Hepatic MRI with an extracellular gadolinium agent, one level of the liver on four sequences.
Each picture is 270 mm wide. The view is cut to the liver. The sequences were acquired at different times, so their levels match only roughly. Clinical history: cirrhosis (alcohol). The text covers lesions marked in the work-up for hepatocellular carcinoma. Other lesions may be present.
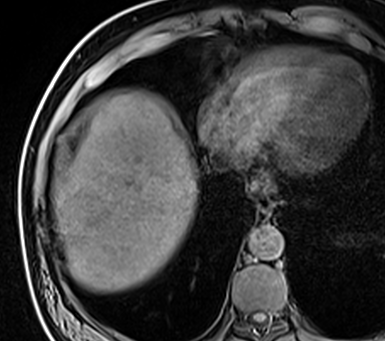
(1/4) Unenhanced T1 fat-sat. A lesion of 13 mm in segment VII is darker than the liver on pre-contrast T1.
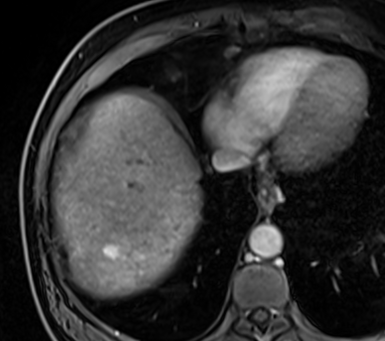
(2/4) T1 fat-sat after contrast, arterial phase. The lesion shows arterial phase hyperenhancement.
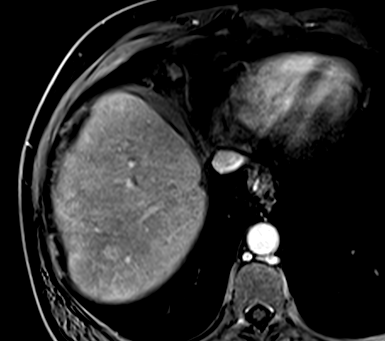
(3/4) Fat-suppressed T1, portal venous phase. The lesion remains hyperintense to the liver in the portal venous phase without washout and has no enhancing capsule.
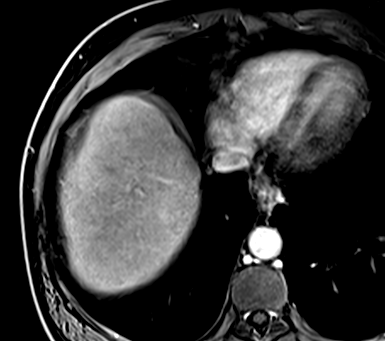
(4/4) Delayed phase T1 with fat suppression. The lesion is not visible in the delayed phase.
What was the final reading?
13 mm lesion in segment VII. LR-2, probably benign. Recorded as a hemangioma.